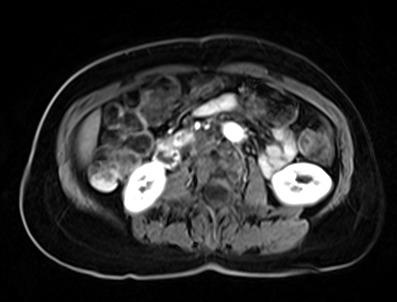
MRI abdomen, liver protocol, axial image.
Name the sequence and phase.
Arterial phase T1 with fat suppression.
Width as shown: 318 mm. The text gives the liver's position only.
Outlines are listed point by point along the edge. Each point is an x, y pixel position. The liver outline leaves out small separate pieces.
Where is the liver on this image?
The outline of the liver runs through 97,111 98,125 95,136 95,146 92,156 86,162 83,162 79,148 81,134 87,120.